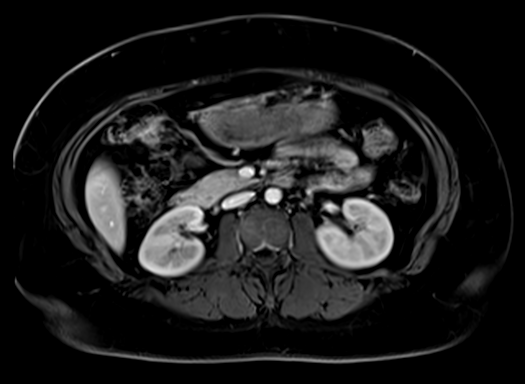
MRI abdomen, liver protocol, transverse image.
T1 fat-sat after contrast, portal venous phase.
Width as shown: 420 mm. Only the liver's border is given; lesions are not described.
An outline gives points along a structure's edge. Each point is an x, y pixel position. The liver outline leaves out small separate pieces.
The outline of the liver runs through (102, 163) (109, 164) (119, 183) (119, 193) (122, 199) (122, 248) (120, 250) (112, 248) (105, 243) (97, 227) (90, 220) (89, 211) (87, 209) (87, 174) (94, 166).